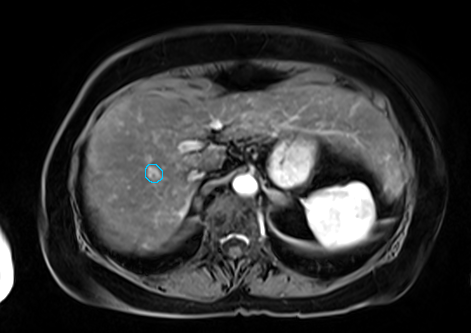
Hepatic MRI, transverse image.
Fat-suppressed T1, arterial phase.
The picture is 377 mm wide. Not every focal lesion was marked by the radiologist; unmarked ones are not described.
Description: Observation of 16 mm in segment VIII. It enhances more than the liver in the arterial phase.
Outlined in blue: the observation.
Conclusion: Recorded diagnosis: HCC.